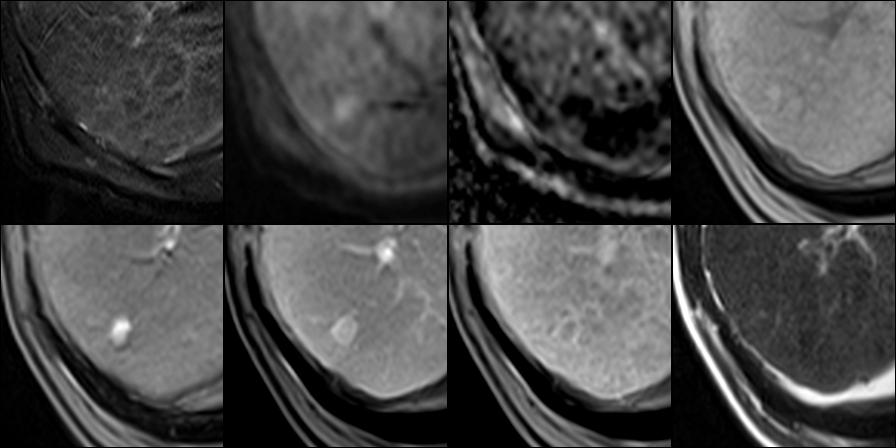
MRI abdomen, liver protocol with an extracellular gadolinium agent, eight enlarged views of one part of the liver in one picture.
Top row, left to right: fat-suppressed T2; high-b DWI; ADC map; pre-contrast T1. Bottom row: arterial phase; portal venous phase; delayed phase; T2 HASTE.
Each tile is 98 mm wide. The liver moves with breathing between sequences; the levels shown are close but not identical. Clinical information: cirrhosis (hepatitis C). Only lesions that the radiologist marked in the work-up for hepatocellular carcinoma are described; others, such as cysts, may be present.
FINDINGS: There is a 15 mm lesion in segment 7. It is hyperintense on high b-value diffusion. It shows arterial phase hyperenhancement. It remains hyperintense to the liver in the portal venous phase without washout. It is darker than the liver in the delayed phase (washout) and is bordered by an enhancing capsule. It cannot be told from the liver on pre-contrast T1.
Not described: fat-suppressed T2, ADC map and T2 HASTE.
Summary: Lesion of 15 mm in segment 7. LI-RADS category LR-5 (definitely HCC). Diagnosed as hepatocellular carcinoma on imaging.